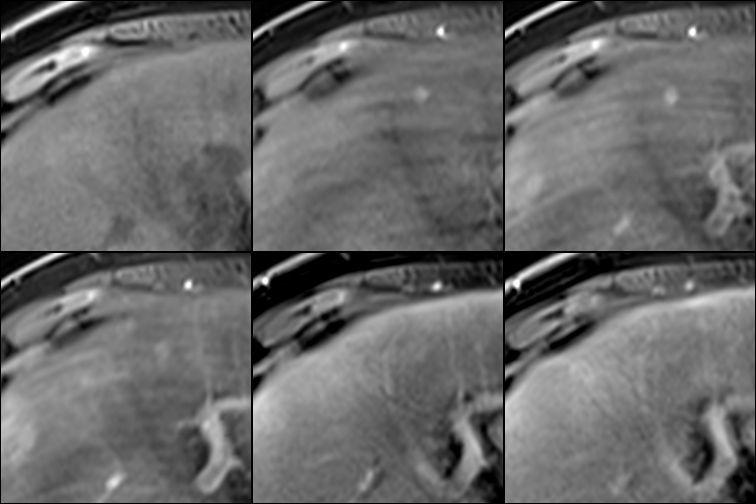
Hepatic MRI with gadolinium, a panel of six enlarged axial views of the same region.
Tiles from left to right. Upper row: pre-contrast T1; arterial phase, first of three in one breath-hold; arterial phase, second of three in one breath-hold. Lower row: arterial phase, third of three in one breath-hold; portal venous phase; delayed phase.
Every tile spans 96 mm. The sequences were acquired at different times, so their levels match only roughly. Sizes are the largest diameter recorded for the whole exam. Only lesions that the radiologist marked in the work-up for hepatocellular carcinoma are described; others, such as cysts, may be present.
A 9 mm observation in segment IV is seen. It shows arterial phase hyperenhancement. It has nearly the same signal as the liver in the portal venous phase and shows no capsule. It has no correlate on pre-contrast T1 or in the delayed phase. Washout in the portal venous phase was recorded for this lesion and is subtle at most on these views.
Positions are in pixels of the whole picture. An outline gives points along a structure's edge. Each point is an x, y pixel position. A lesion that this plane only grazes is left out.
On the third arterial phase tile, the outline of the observation runs through 161,342 165,342 169,348 166,359 157,355 157,345. On the portal venous phase tile, the outline of the observation runs through 415,341 424,346 423,357 409,356 406,345. Major LI-RADS features recorded: arterial phase hyperenhancement and washout. LI-RADS category LR-4 (probably HCC). Recorded as a presumed dysplastic nodule; not diagnosed as HCC.